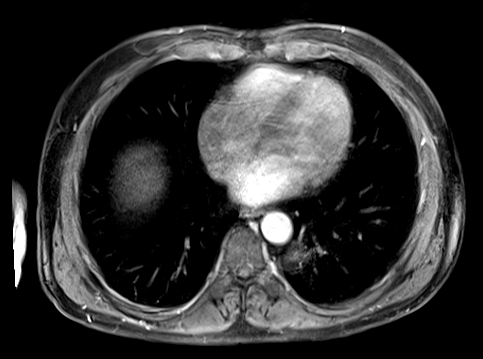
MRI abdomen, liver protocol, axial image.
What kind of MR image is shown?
Portal venous phase T1 with fat suppression.
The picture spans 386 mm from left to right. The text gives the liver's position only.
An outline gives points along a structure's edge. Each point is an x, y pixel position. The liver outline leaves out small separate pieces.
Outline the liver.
The outline of the liver runs through 131,150 153,151 171,170 171,181 165,197 155,209 146,213 131,213 123,209 116,200 113,190 113,182 119,160 127,151.